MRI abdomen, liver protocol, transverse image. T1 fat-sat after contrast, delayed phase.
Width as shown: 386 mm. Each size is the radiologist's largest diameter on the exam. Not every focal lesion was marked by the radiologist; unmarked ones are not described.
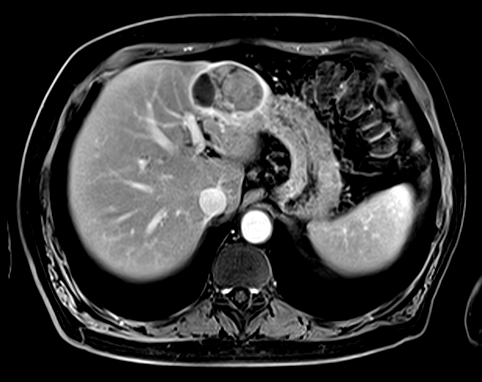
- Findings: A 62 mm lesion in segments 2 and 3 is seen. It is darker than the liver in the delayed phase (washout) and has an enhancing capsule.
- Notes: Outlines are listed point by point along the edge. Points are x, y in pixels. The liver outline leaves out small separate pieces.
- Impression: Reading of the full exam: LI-RADS LR-5. Diagnosed as hepatocellular carcinoma on imaging.
Liver outline: 214,60 235,60 251,66 263,75 274,91 273,101 257,121 252,142 245,147 245,172 243,174 240,191 229,209 209,222 198,251 179,270 171,274 164,274 162,276 150,278 131,278 121,274 112,273 102,265 87,248 85,248 82,240 75,231 74,224 69,215 69,205 72,199 69,194 69,168 71,166 72,156 80,134 80,127 91,109 91,101 102,85 110,80 115,80 124,72 141,63 199,63 201,61.